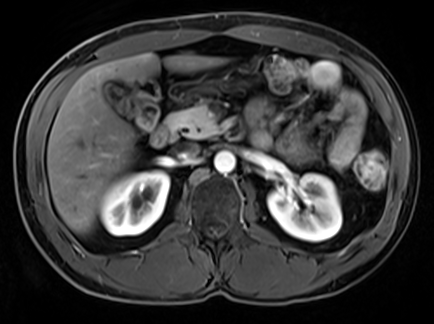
Liver MRI, axial image.
T1 fat-sat after contrast, arterial phase.
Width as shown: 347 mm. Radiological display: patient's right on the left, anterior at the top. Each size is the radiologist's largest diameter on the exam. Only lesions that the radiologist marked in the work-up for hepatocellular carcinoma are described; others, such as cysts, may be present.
No HCC was found on this exam. No cirrhosis was recorded.
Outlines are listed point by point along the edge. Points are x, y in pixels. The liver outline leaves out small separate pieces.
Liver outline: (149, 55) (155, 55) (159, 61) (158, 71) (153, 76) (145, 78) (137, 77) (131, 80) (106, 78) (100, 84) (99, 96) (102, 103) (106, 109) (113, 116) (122, 121) (132, 133) (130, 143) (132, 162) (127, 169) (117, 176) (100, 194) (93, 214) (92, 230) (89, 232) (82, 232) (75, 228) (64, 217) (59, 210) (54, 196) (54, 186) (53, 179) (51, 177) (49, 159) (51, 148) (50, 144) (56, 125) (74, 88) (90, 71) (114, 61). A separate part of the liver in this plane: (178, 57) (209, 57) (226, 58) (229, 60) (211, 68) (199, 69) (190, 72) (176, 72) (166, 67) (164, 61) (165, 58).